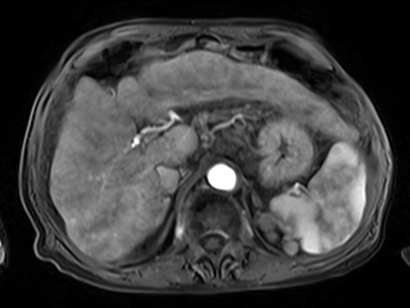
Hepatic MRI, axial slice.
T1 fat-sat after contrast, arterial phase.
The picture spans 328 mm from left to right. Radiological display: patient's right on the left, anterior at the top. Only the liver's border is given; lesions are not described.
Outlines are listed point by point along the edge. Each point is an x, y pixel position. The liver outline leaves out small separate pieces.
The outline of the liver runs through (193, 53) (216, 53) (235, 65) (288, 78) (313, 99) (325, 104) (346, 128) (356, 132) (356, 136) (334, 135) (310, 127) (275, 103) (235, 94) (219, 100) (169, 103) (164, 108) (166, 116) (162, 118) (143, 114) (140, 120) (128, 112) (131, 133) (126, 145) (133, 151) (145, 151) (181, 128) (193, 132) (195, 145) (179, 162) (160, 161) (152, 166) (158, 179) (156, 188) (162, 201) (167, 201) (164, 213) (152, 228) (126, 249) (110, 256) (79, 248) (69, 236) (68, 224) (52, 195) (50, 176) (82, 80) (95, 84) (119, 108) (123, 81) (131, 79) (139, 84) (142, 73) (152, 66) (170, 64).